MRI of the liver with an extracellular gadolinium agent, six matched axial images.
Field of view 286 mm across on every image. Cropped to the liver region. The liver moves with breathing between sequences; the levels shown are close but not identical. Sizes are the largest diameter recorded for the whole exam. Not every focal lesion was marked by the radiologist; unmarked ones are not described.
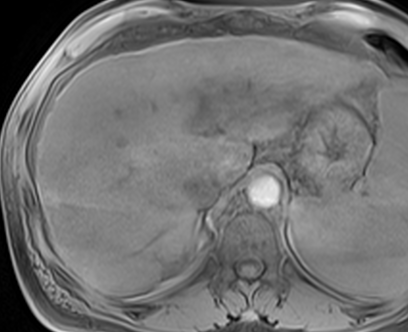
Image 1: Fat-suppressed T1 before contrast. The 1.2 cm nodule in segment IV has no correlate on pre-contrast T1.
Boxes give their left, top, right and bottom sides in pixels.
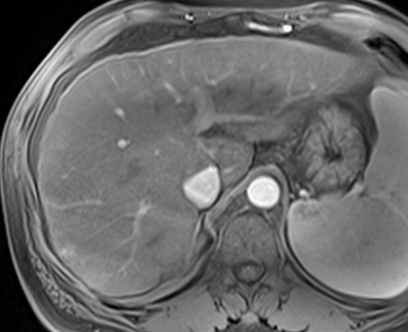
Image 2: Fat-suppressed T1, arterial phase. The nodule in segment IV has nearly the same signal as the liver in the arterial phase. The nodule in segment IV lies within left=139, top=93, right=149, bottom=104.
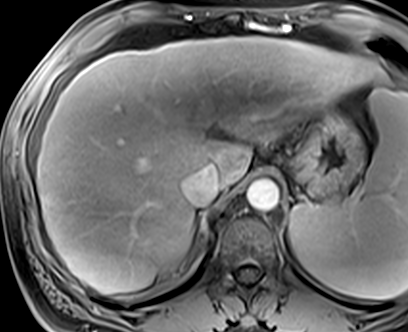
Image 3: T1 fat-sat after contrast, portal venous phase. The nodule in segment IV shows washout in the portal venous phase. The nodule in segment IV lies within left=143, top=93, right=152, bottom=101.
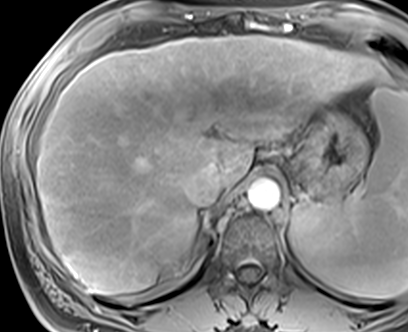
Image 4: T1 fat-sat after contrast, delayed phase. The nodule in segment IV washes out in the delayed phase. The nodule in segment IV lies within left=143, top=90, right=153, bottom=102.
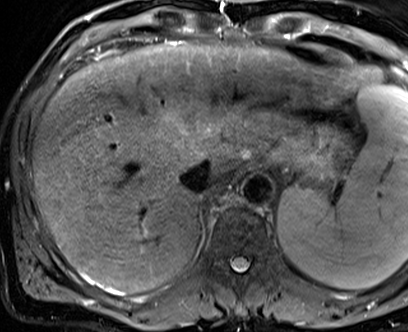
Image 5: T2 with fat suppression. The nodule in segment IV has no correlate on T2.
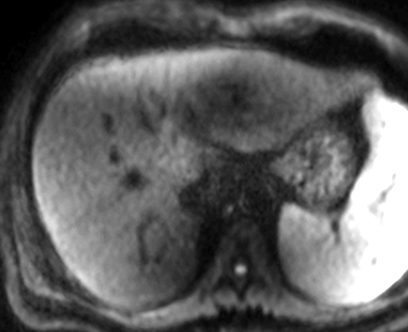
Image 6: DWI at high b-value (b = 600 s/mm²). The nodule in segment IV has no correlate on high b-value diffusion.
The radiologist also recorded an enhancing capsule. Arterial phase hyperenhancement was recorded for this lesion but is not obvious on these images. Major features: arterial phase hyperenhancement, washout and an enhancing capsule. LI-RADS category LR-5 (definitely HCC). HCC by imaging criteria. A further 1.8 cm segment VII nodule is also in view (LR-5, HCC by imaging). Another marked finding is a 1.3 cm segment VII nodule (LR-5, HCC by imaging).